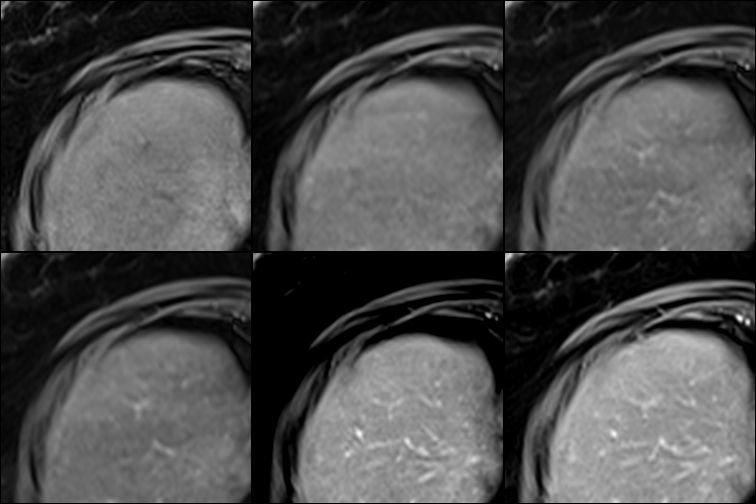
MRI abdomen, liver protocol with gadolinium, six enlarged views of one part of the liver in one picture.
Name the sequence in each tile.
Top row, left to right: pre-contrast T1; arterial phase, first of three in one breath-hold; second of three arterial acquisitions. Bottom row: arterial phase, third of three in one breath-hold; portal venous phase; delayed phase.
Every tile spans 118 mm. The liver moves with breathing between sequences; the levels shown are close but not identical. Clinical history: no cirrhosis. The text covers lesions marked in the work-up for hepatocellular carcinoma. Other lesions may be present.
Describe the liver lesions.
No hepatocellular carcinoma was diagnosed in this patient.